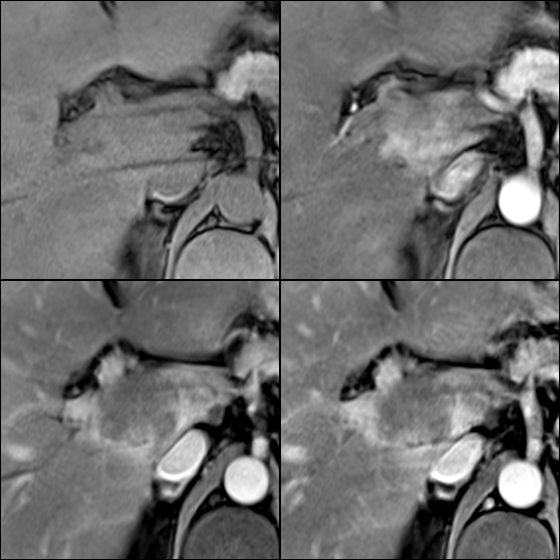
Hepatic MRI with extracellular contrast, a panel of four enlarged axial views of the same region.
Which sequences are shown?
Top row, left to right: pre-contrast T1; arterial phase. Bottom row: portal venous phase; delayed phase.
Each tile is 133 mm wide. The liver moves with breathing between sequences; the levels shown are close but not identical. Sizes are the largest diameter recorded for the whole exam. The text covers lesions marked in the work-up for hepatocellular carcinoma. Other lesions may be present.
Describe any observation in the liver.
This image shows a 70 mm observation in segment I. It is hypointense on pre-contrast T1. It enhances more than the liver in the arterial phase. It is partly darker than the liver in the portal venous phase (subtle washout) and has an enhancing capsule. It shows washout in the delayed phase.
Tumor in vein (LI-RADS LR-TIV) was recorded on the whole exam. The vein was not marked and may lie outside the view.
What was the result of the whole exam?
70 mm observation in segment I. Further features on the exam: mosaic architecture. Recorded diagnosis: HCC.